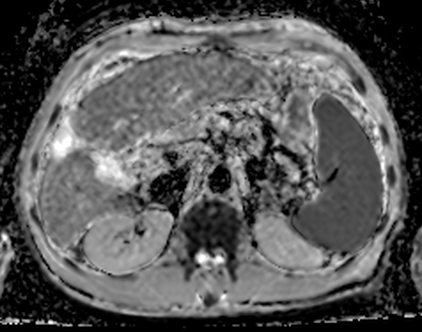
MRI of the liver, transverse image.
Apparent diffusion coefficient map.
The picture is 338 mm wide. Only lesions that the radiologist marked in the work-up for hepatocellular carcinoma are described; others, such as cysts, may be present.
{"findings": "Observation of 29 mm in segment 5. It can be seen on the ADC map. It is cut away from its widest part here.", "impression": "Reading of the full exam: LI-RADS category LR-5 (definitely HCC). Biopsy showed well differentiated hepatocellular carcinoma."}